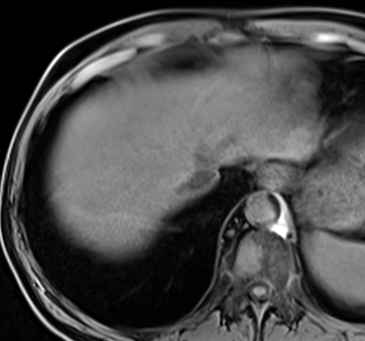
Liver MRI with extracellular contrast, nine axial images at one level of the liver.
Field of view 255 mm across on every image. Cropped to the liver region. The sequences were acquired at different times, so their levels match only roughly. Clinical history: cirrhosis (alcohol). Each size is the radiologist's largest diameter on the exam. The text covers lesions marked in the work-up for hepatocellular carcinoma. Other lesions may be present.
(1/9) Unenhanced T1 fat-sat.
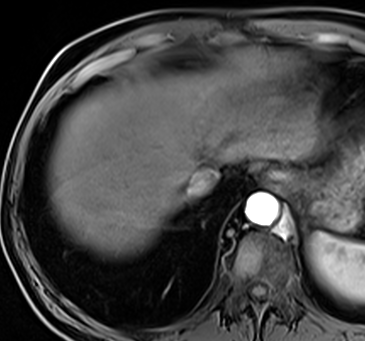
(2/9) Arterial phase T1 with fat suppression.
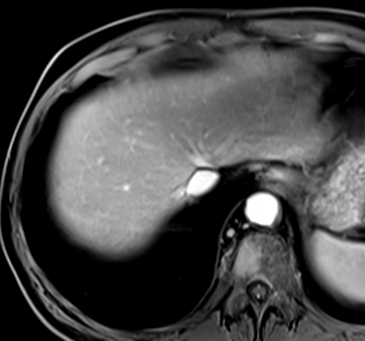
(3/9) T1 fat-sat after contrast, portal venous phase.
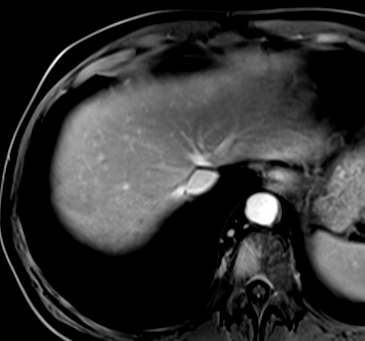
(4/9) T1 fat-sat after contrast, delayed phase.
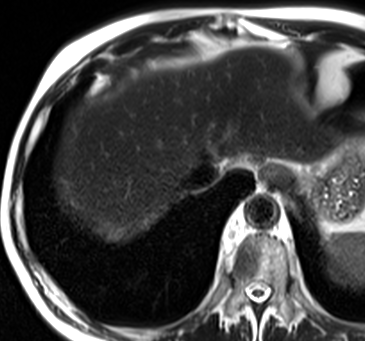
(5/9) T2 HASTE.
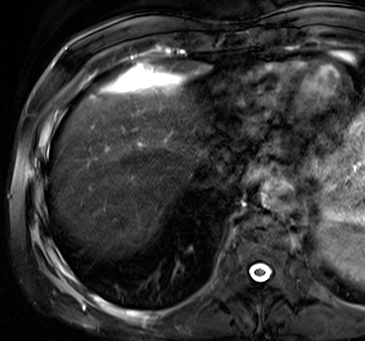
(6/9) T2 with fat suppression.
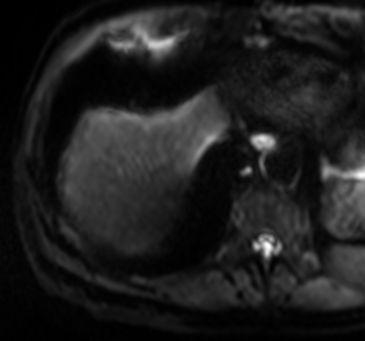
(7/9) DWI at low b-value, b50.
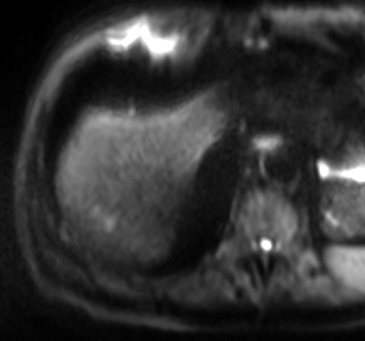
(8/9) Diffusion-weighted, high b-value, b600.
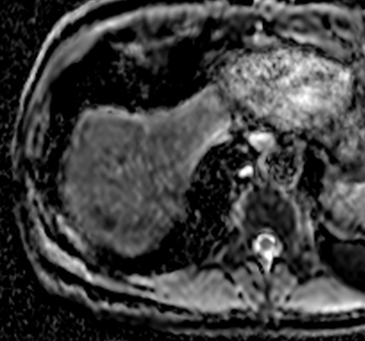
(9/9) Apparent diffusion coefficient map.
Summary: This patient had no HCC.